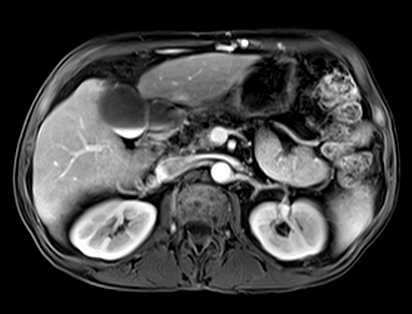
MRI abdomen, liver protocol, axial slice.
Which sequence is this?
T1 fat-sat after contrast, portal venous phase.
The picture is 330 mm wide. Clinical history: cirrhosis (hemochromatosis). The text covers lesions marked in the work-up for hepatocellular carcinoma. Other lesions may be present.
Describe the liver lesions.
Lesion of 15 mm in segment 5. It shows no washout in the portal venous phase and shows no capsule.
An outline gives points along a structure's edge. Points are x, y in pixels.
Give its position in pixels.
Outline of the lesion: 104,142 108,145 109,151 105,156 102,156 102,144.
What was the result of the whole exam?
On the whole exam it was read as LI-RADS category LR-4 (probably HCC). Biopsy: moderately differentiated hepatocellular carcinoma.